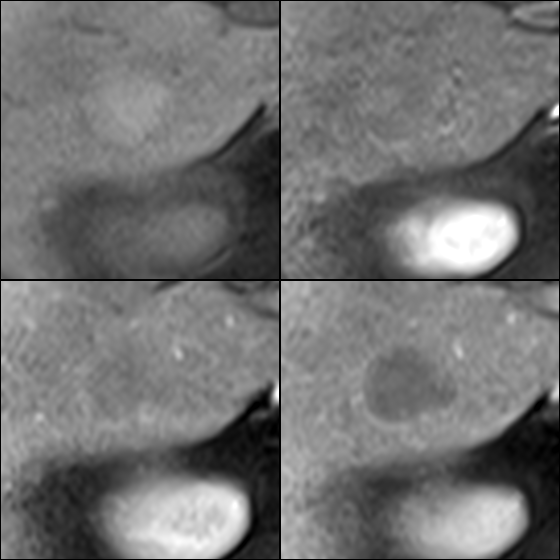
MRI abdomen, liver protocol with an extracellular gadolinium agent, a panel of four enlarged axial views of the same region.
Tiles from left to right. Upper row: pre-contrast T1; arterial phase. Lower row: portal venous phase; delayed phase.
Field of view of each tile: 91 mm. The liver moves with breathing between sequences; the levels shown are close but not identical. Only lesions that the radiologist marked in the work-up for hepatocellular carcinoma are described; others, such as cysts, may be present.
{"findings": "A 3.4 cm lesion in segment 5 is seen. It has high signal on pre-contrast T1. It has nearly the same signal as the liver in the arterial phase. It is darker than the liver in the portal venous phase (washout). It washes out in the delayed phase. The radiologist also recorded an enhancing capsule. Arterial phase hyperenhancement was recorded for this lesion but is not obvious on these views.", "impression": "3.4 cm segment 5 lesion. Also recorded: nodule-in-nodule architecture and fat in the lesion. LI-RADS category LR-5 (definitely HCC). Biopsy: well differentiated hepatocellular carcinoma."}